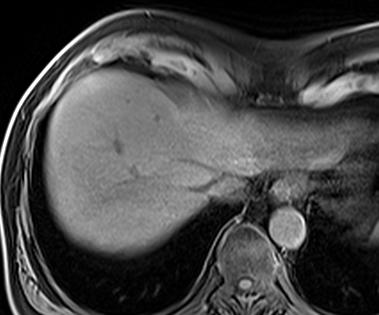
MRI of the liver with an extracellular gadolinium agent, seven axial images at one level of the liver.
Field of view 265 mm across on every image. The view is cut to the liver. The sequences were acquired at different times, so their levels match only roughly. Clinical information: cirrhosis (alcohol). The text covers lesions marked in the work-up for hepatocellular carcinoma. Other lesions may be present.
(1/7) Fat-suppressed T1 before contrast. A 30 mm lesion in segment 7 has low signal on pre-contrast T1.
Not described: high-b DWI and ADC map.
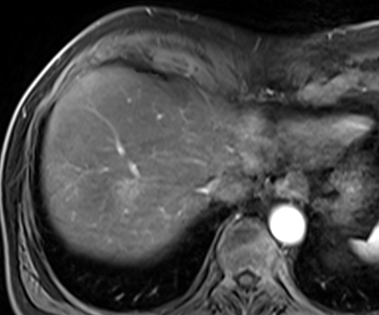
(2/7) Fat-suppressed T1, arterial phase. The lesion shows arterial phase hyperenhancement.
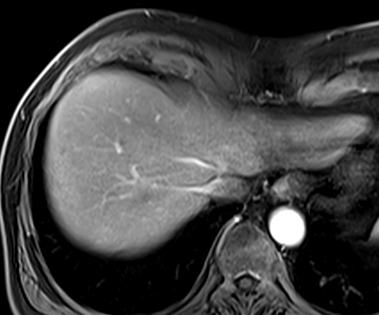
(3/7) T1 fat-sat after contrast, portal venous phase. The lesion is partly darker than the liver in the portal venous phase (subtle washout).
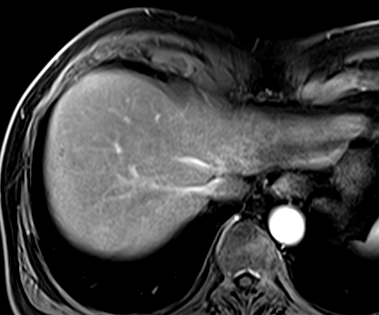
(4/7) Delayed phase T1 with fat suppression. The lesion has nearly the same signal as the liver in the delayed phase.
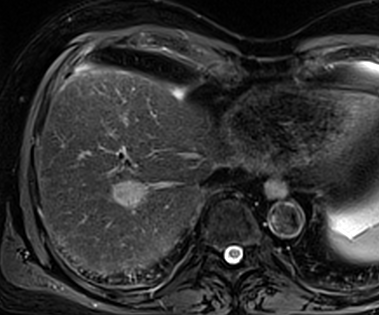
(5/7) T2 fat-sat. The lesion is brighter than the liver on T2.
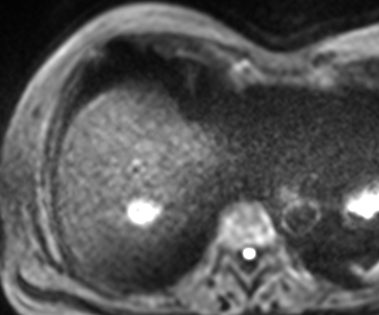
(6/7) DWI at high b-value (b = 800 s/mm²).
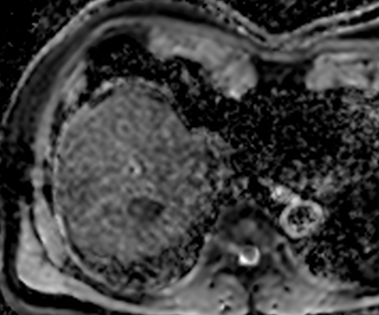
(7/7) ADC map.
Findings: The radiologist also recorded an enhancing capsule. It is cut away from its widest part on these views.
Summary: 30 mm segment 7 lesion. Major LI-RADS features recorded: arterial phase hyperenhancement, washout and an enhancing capsule. LI-RADS category LR-5 (definitely HCC). Biopsy showed poorly differentiated hepatocellular carcinoma.